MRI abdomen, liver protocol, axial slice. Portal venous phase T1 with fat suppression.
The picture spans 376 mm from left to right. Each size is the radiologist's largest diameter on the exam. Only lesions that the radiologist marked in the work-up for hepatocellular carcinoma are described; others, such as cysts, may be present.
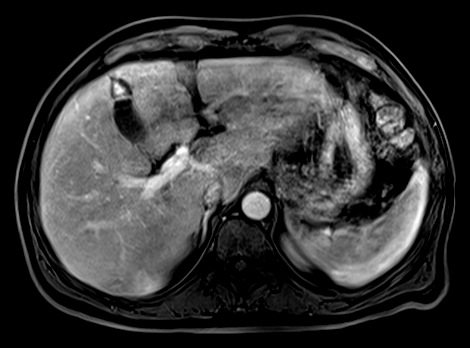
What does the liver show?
This patient had no HCC. Background: cirrhosis.